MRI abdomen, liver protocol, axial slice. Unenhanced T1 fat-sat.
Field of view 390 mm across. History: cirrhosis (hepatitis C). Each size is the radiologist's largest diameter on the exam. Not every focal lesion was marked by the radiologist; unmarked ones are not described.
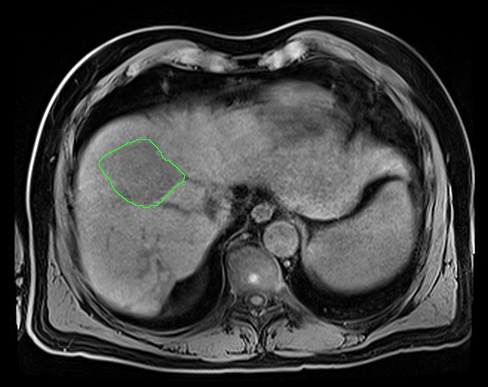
Reading: There is a 7.0 cm segment VIII mass. It is hypointense on pre-contrast T1.
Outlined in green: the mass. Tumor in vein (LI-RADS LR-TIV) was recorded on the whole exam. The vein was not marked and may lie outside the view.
Conclusion: Recorded as hepatocellular carcinoma.